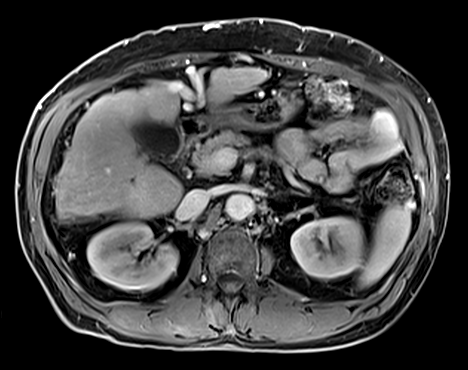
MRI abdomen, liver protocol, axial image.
Portal venous phase T1 with fat suppression.
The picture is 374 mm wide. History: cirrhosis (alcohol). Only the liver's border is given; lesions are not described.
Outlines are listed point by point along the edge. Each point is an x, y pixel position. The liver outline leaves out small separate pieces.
The liver's border passes through (162, 87) (166, 87) (166, 90) (170, 94) (177, 95) (178, 111) (175, 119) (171, 123) (166, 123) (160, 119) (142, 119) (127, 126) (125, 134) (139, 149) (145, 164) (156, 166) (169, 173) (169, 175) (175, 179) (180, 191) (177, 201) (166, 211) (153, 212) (151, 214) (141, 214) (129, 208) (114, 208) (108, 211) (93, 212) (91, 214) (77, 214) (62, 217) (60, 213) (60, 183) (65, 172) (66, 162) (78, 138) (86, 115) (96, 103) (106, 96) (112, 96) (127, 90) (153, 90). A separate part of the liver in this plane: (216, 71) (260, 71) (264, 72) (264, 77) (251, 85) (234, 89) (226, 99) (216, 99) (212, 95) (213, 74).